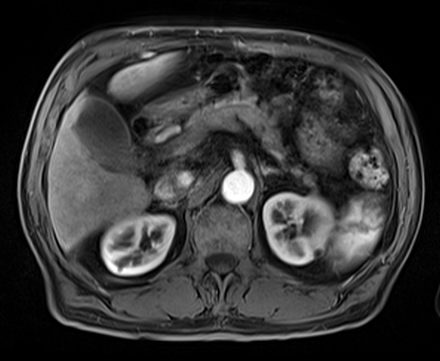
Hepatic MRI, axial slice.
T1 fat-sat after contrast, arterial phase.
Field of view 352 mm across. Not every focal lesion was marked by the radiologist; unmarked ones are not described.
- Findings: A lesion of 30 mm in segment V is seen. It shows arterial phase hyperenhancement. This slice passes off its center.
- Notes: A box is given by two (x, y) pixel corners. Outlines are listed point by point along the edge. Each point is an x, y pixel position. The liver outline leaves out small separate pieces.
- Position: Position of the lesion: (77, 180)-(98, 202).
- Impression: On the whole exam it was read as LR-5 (definitely HCC). Diagnosed as hepatocellular carcinoma on imaging.
Liver outline: (78, 102) (81, 103) (80, 107) (71, 119) (71, 136) (77, 148) (101, 173) (117, 178) (128, 178) (139, 182) (144, 187) (144, 199) (138, 206) (114, 215) (87, 230) (79, 237) (73, 246) (69, 246) (63, 241) (57, 230) (54, 222) (50, 197) (53, 191) (53, 160) (59, 145) (60, 136) (69, 113). A separate part of the liver in this plane: (166, 56) (171, 56) (174, 60) (153, 80) (138, 90) (126, 93) (116, 92) (111, 89) (115, 79) (124, 71) (137, 66) (146, 65) (155, 59).